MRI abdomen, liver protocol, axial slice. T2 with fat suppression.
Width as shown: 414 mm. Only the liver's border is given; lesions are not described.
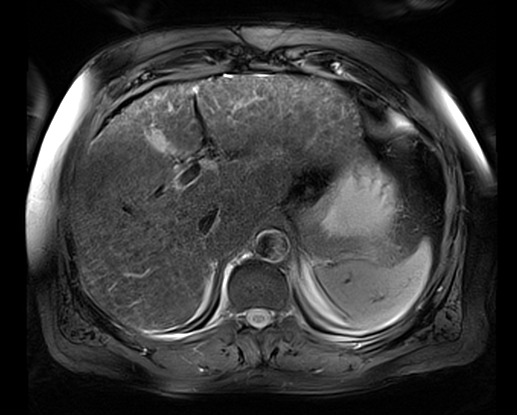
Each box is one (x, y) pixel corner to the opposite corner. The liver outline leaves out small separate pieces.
Bounding box of the liver: (77, 79) to (356, 325).